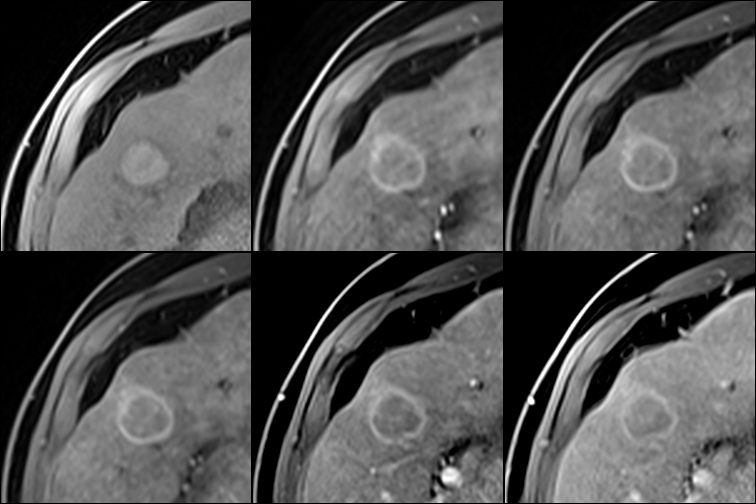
MRI of the liver with gadolinium, six enlarged views of one part of the liver in one picture.
Top row, left to right: pre-contrast T1; arterial phase, first of three in one breath-hold; second of three arterial acquisitions. Bottom row: arterial phase, third of three in one breath-hold; portal venous phase; delayed phase.
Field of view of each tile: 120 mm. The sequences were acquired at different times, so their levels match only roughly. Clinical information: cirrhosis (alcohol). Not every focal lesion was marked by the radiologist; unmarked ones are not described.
Reading: A 28 mm lesion in segment 8 is seen. It is hyperintense on pre-contrast T1. It is hyperintense in the arterial phase. It has nearly the same signal as the liver in the portal venous phase and has an enhancing capsule. It has nearly the same signal as the liver in the delayed phase.
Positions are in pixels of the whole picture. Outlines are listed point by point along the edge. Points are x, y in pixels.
On the portal venous phase tile, the outline of the lesion runs through 385,389 403,391 416,399 424,410 426,422 418,435 403,438 398,443 384,443 375,437 370,425 370,409.
IMPRESSION: 28 mm lesion in segment 8. LR-5, definitely HCC. Diagnosed as hepatocellular carcinoma on imaging.